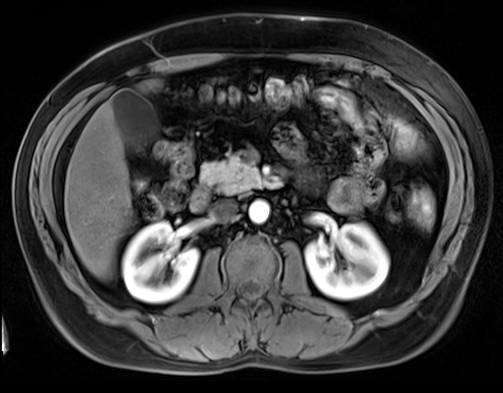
MRI of the liver, axial slice.
T1 fat-sat after contrast, arterial phase.
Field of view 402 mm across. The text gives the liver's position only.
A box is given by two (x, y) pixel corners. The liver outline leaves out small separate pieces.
The liver lies within (66, 104)-(129, 279).